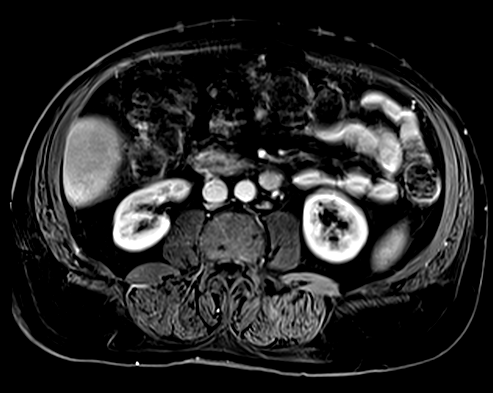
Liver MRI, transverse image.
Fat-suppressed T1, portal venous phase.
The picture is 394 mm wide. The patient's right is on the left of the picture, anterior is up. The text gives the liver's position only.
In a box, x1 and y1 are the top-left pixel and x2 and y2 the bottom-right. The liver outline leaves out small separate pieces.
The liver lies within x1=64 y1=118 x2=121 y2=206.